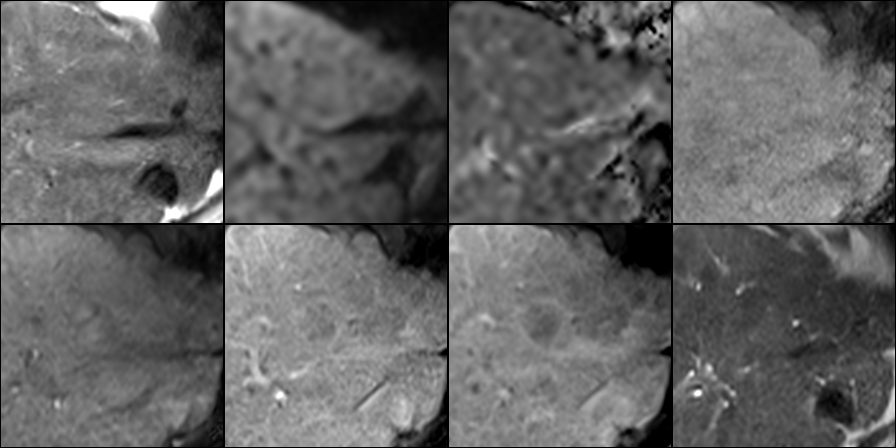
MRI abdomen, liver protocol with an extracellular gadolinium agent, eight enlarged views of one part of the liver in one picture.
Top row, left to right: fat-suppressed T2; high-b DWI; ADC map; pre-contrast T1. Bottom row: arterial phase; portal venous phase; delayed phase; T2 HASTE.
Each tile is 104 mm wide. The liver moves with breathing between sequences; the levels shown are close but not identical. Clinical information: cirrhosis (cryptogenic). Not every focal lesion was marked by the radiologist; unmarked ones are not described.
FINDINGS: There is a 3.1 cm lesion in segment 4. It has nearly the same signal as the liver on pre-contrast T1. It has nearly the same signal as the liver in the arterial phase. It shows washout in the portal venous phase. It is darker than the liver in the delayed phase (washout). It has no correlate on T2, on high b-value diffusion or on the ADC map. The radiologist also recorded an enhancing capsule. Arterial phase hyperenhancement was recorded for this lesion but is not obvious on these views. No restricted diffusion is seen.
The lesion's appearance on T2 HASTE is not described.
IMPRESSION: Lesion of 3.1 cm in segment 4. Major features: arterial phase hyperenhancement, washout and an enhancing capsule. Also recorded: fat in the lesion. LI-RADS LR-5. HCC by imaging criteria.